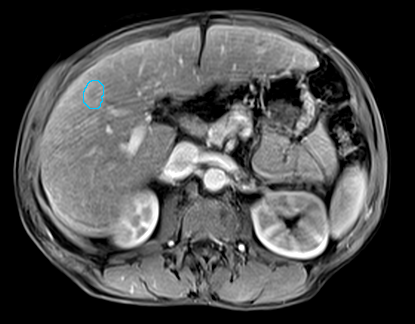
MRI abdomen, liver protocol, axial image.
Portal venous phase T1 with fat suppression.
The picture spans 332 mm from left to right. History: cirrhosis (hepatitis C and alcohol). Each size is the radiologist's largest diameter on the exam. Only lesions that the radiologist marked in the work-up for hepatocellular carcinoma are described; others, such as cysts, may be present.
This image shows a lesion of 2.2 cm in segment V. It has nearly the same signal as the liver in the portal venous phase and is bordered by an enhancing capsule. The radiologist also recorded washout in the portal venous phase, which is at most subtle on this image.
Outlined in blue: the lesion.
On the whole exam it was read as LR-5, definitely HCC. Biopsy: poorly differentiated hepatocellular carcinoma.